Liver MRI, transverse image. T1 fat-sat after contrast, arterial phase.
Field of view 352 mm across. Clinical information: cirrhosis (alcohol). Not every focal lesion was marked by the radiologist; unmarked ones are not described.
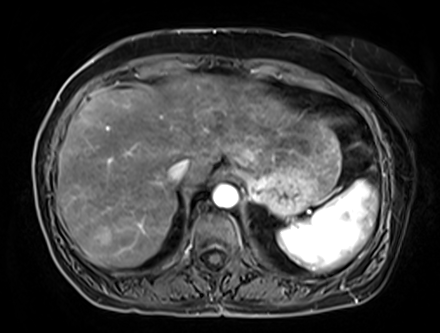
Reading: Mass of 30 mm in segment VII. It is hyperenhancing in the arterial phase. This slice passes off its center.
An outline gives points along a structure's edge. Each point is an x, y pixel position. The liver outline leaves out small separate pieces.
The outline of the mass runs through 100,227 106,227 110,233 110,243 106,248 103,246 101,239 97,236 97,230.
Conclusion: Reading of the full exam: LI-RADS LR-5. HCC by imaging criteria.
The outline of the liver runs through 187,80 199,80 226,85 267,104 280,106 290,111 306,114 315,118 327,129 336,147 338,172 335,180 325,190 322,181 307,169 288,163 252,166 241,162 231,151 228,151 225,154 220,155 196,183 191,186 187,186 188,178 198,165 198,159 195,156 179,157 168,163 162,170 162,175 171,186 172,191 166,212 164,228 153,248 140,261 132,263 118,263 95,257 79,246 65,228 61,219 61,185 63,166 68,141 73,129 85,112 105,98 126,91 140,91 150,93 152,95 163,96 173,86.